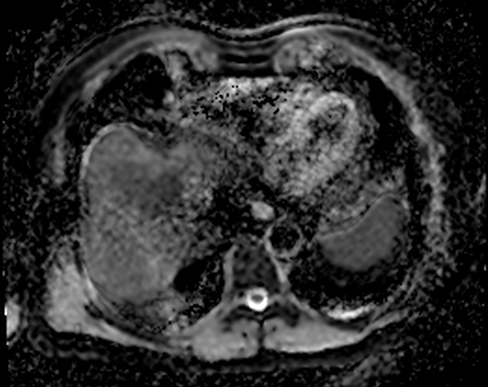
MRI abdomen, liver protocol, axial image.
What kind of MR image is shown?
ADC map.
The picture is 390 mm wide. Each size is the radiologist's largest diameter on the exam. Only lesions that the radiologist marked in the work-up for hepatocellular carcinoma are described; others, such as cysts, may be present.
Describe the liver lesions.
A 7.0 cm segment 8 lesion is seen. It is dark on the ADC map.
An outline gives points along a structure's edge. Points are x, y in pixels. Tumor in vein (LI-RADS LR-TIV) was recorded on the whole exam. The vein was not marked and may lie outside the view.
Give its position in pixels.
Outline of the lesion: 120,159 143,164 151,179 162,175 173,177 179,183 175,200 157,215 147,215 127,199 113,193 104,182 98,163.
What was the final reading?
Recorded diagnosis: HCC.